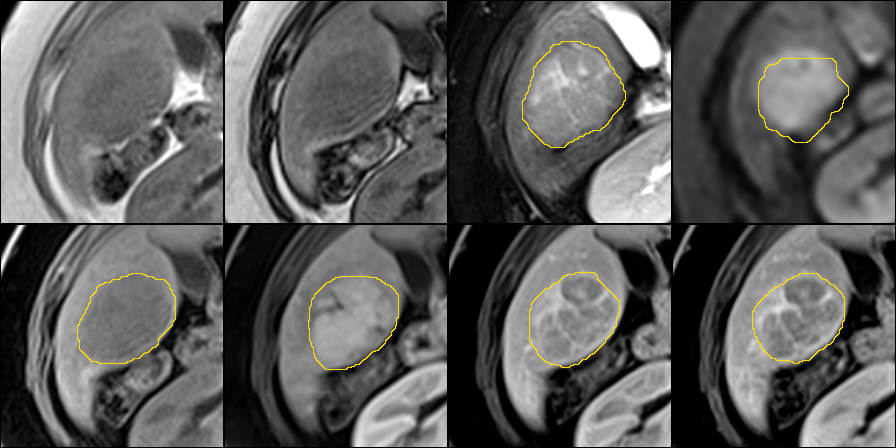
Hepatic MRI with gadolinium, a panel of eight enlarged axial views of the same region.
Tiles from left to right. Upper row: in-phase T1; opposed-phase T1; fat-suppressed T2; high-b DWI. Lower row: pre-contrast T1; arterial phase; portal venous phase; delayed phase.
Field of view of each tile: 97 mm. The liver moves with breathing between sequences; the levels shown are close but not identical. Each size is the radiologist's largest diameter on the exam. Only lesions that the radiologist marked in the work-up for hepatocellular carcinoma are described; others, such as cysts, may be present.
Reading: A 47 mm lesion in segment 5 is seen. It is brighter than the liver on T2. It is hyperintense on high b-value diffusion. It has low signal on pre-contrast T1. It shows arterial phase hyperenhancement. It is darker than the liver in the portal venous phase (washout) and has an enhancing capsule. It shows washout in the delayed phase.
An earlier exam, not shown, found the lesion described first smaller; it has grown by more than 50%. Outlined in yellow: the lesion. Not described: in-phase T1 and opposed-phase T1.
Impression: 47 mm lesion in segment 5. Further features on the exam: mosaic architecture. LR-5 (definitely HCC). Biopsy: well differentiated hepatocellular carcinoma.